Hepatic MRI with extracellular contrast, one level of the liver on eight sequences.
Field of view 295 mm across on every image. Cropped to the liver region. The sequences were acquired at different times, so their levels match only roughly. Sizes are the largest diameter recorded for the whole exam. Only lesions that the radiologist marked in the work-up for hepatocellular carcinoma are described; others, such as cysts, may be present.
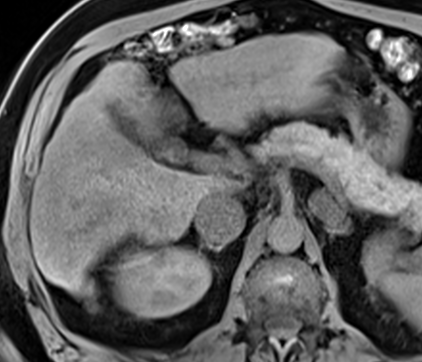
(1/8) Unenhanced T1 fat-sat. The 32 mm observation in segment VI is not visible on pre-contrast T1.
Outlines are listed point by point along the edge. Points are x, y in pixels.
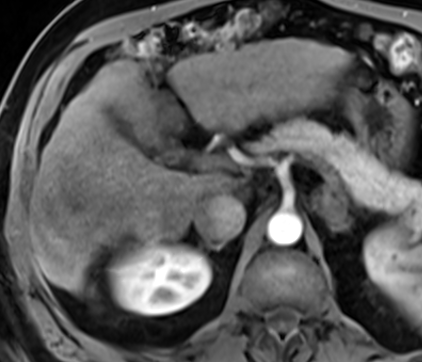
(2/8) First of three arterial acquisitions.
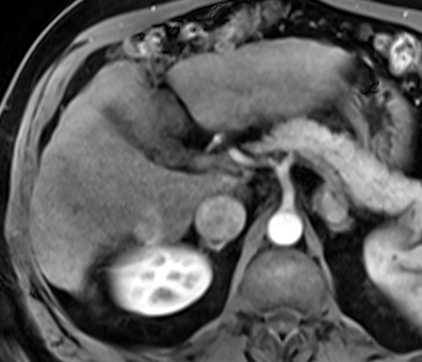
(3/8) Arterial phase, second of three in one breath-hold.
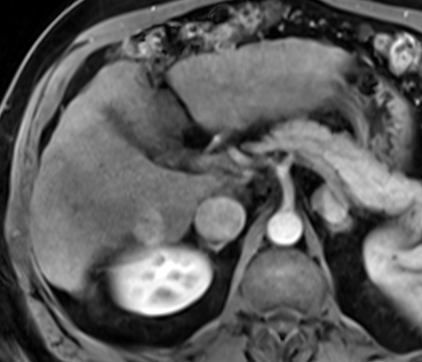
(4/8) Arterial phase, third of three in one breath-hold. The observation enhances more than the liver in the arterial phase. Outline of the observation: 150,209 155,210 159,214 162,224 163,237 155,244 143,242 135,235 138,223 147,215.
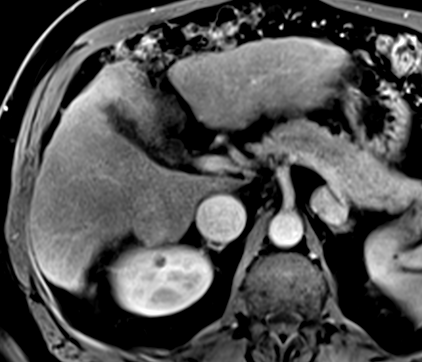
(5/8) T1 fat-sat after contrast, portal venous phase. The observation does not wash out in the portal venous phase and has a non-enhancing capsule. Outline of the observation: 146,210 158,210 166,218 166,231 164,233 164,239 160,243 146,243 136,231 136,218 140,212.
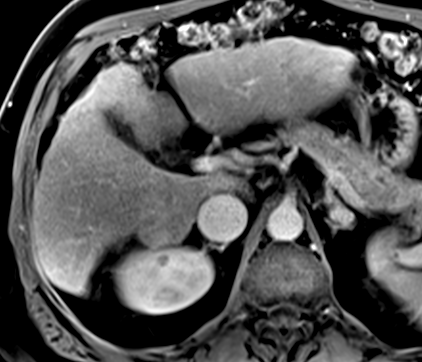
(6/8) Delayed phase T1 with fat suppression. The observation is about isointense to the liver in the delayed phase. The outline of the observation runs through 147,217 160,217 163,219 163,229 169,236 167,242 163,244 149,244 141,239 141,223.
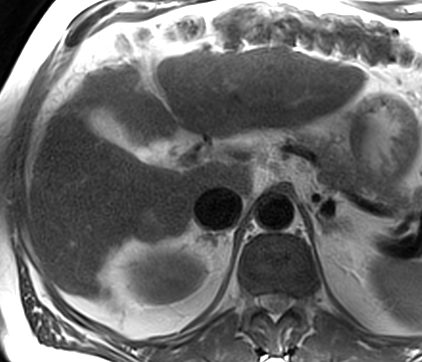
(7/8) T2 with incomplete fat suppression. The observation is mildly hyperintense on T2. The outline of the observation runs through 145,207 154,207 158,211 163,226 163,236 154,242 147,242 136,229 136,214 140,209.
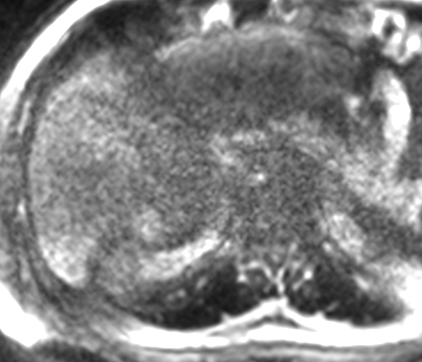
(8/8) DWI at high b-value, b800. The observation has high signal on high b-value diffusion. The outline of the observation runs through 151,210 156,211 161,216 161,221 159,223 159,230 154,237 145,238 137,228 137,219 145,211.
Reading: An enhancing capsule in the delayed phase was recorded for this lesion. Washout in the delayed phase was recorded for this lesion and is subtle at most on these images.
Impression: 32 mm observation in segment VI. LR-5, definitely HCC. Diagnosed as hepatocellular carcinoma on imaging.